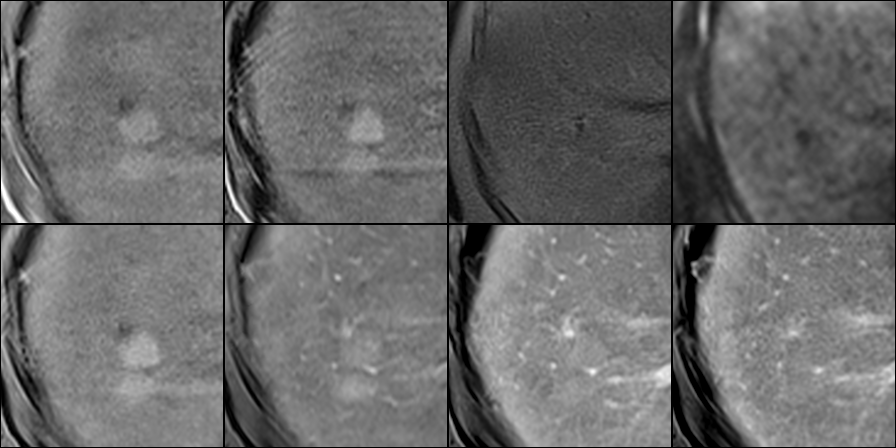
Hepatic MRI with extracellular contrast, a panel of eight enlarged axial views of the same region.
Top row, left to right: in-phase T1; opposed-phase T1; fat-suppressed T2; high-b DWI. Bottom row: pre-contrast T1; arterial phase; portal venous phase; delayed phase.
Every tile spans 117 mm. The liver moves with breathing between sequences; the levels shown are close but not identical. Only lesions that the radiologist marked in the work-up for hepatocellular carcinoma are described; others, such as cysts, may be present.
This image shows a 26 mm segment 8 lesion. It is hyperintense on pre-contrast T1. It is brighter than the liver in the arterial phase. It does not wash out in the portal venous phase and has no enhancing capsule. It is not visible on T2, on high b-value diffusion or in the delayed phase.
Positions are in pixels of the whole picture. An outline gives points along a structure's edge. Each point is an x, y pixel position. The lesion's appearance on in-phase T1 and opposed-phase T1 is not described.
Outline of the lesion on the pre-contrast T1 tile: (139, 331) (146, 331) (149, 334) (149, 341) (156, 348) (159, 361) (156, 364) (129, 367) (118, 358) (118, 344) (121, 341) (134, 341). Major features: arterial phase hyperenhancement. LI-RADS category LR-3 (intermediate probability of malignancy). The major features alone would give LR-4; the radiologist chose one step lower. The radiologist's working diagnosis was a dysplastic nodule.